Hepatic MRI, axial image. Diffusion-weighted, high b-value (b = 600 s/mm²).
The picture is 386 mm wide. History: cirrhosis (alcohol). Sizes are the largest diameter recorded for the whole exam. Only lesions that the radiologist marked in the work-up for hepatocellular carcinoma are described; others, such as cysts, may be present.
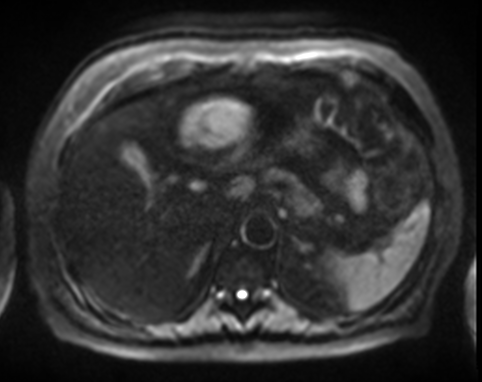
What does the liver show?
This image shows a lesion of 62 mm in segments 2 and 3. It is markedly hyperintense on high b-value diffusion.
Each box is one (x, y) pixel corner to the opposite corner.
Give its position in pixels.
The lesion lies within (178, 95) to (253, 148).